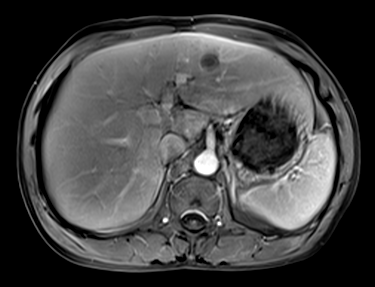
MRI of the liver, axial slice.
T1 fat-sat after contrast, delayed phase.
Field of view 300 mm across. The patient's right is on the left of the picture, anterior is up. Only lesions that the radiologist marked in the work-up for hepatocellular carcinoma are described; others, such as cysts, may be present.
- Findings: An 18 mm segment II lesion is seen. It is darker than the liver in the delayed phase (washout). An enhancing capsule in the delayed phase was recorded for this lesion.
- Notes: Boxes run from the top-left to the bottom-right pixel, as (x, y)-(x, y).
- Position: Bounding box of the lesion: (200, 54)-(218, 71).
- Impression: On the whole exam it was read as LI-RADS LR-5. Diagnosed as hepatocellular carcinoma on imaging.